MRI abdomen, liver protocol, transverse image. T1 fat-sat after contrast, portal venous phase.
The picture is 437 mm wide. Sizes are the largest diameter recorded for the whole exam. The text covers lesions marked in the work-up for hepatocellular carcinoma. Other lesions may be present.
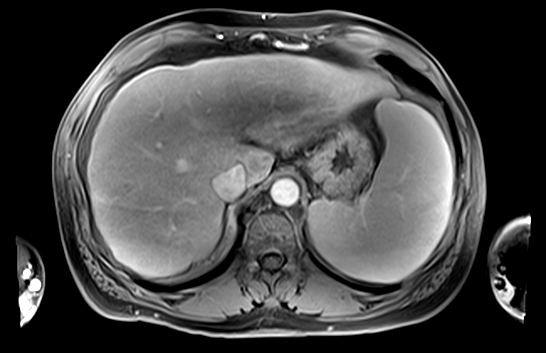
{"findings": "This image shows a nodule of 18 mm in segment 7. It shows subtle washout in the portal venous phase. The radiologist also recorded an enhancing capsule in the portal venous phase. 12 mm nodule in segment 4. It is partly darker than the liver in the portal venous phase (subtle washout). An enhancing capsule in the portal venous phase was recorded for this lesion.",
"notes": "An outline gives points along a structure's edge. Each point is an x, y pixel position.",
"position": "The outline of the nodule in segment 7 runs through 126,182 137,182 140,185 140,190 133,194 126,194 123,191 123,185. Outline of the nodule in segment 4: 183,101 190,104 191,106 189,110 181,109 180,104.", "impression": "Whole exam. The nodule in segment 7: LR-5, HCC by imaging. The nodule in segment 4: LR-5, HCC by imaging."}